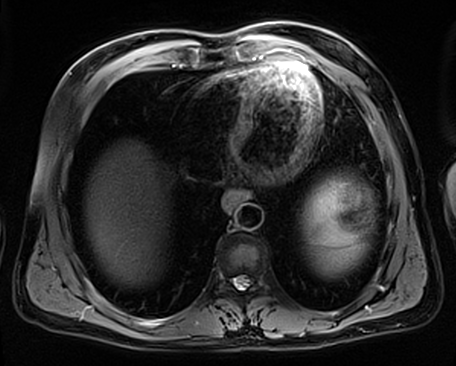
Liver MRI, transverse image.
Fat-suppressed T2.
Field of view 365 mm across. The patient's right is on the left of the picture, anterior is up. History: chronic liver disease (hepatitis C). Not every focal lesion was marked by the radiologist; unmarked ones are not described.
IMPRESSION: No HCC was found on this exam.
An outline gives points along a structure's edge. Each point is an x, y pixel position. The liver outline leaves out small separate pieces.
Liver outline: 116,139 128,139 145,145 157,157 163,170 166,195 168,197 168,229 166,231 165,252 163,254 162,266 156,278 151,283 125,283 110,277 99,266 94,258 93,252 88,243 87,233 85,231 85,200 87,198 87,183 96,165 97,159.